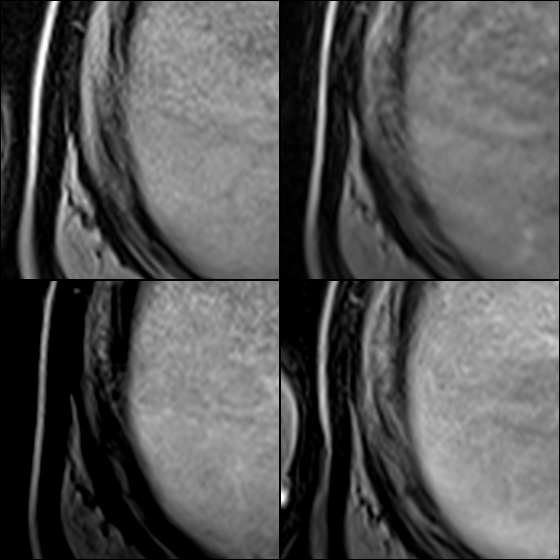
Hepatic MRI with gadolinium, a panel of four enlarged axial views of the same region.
Top row, left to right: pre-contrast T1; arterial phase. Bottom row: portal venous phase; delayed phase.
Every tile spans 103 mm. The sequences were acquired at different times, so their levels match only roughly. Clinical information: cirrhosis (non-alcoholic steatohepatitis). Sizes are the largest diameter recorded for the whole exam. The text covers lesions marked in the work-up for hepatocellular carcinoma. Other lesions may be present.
Summary: This patient had no HCC.